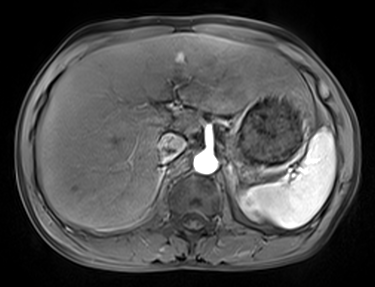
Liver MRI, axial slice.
Fat-suppressed T1, arterial phase.
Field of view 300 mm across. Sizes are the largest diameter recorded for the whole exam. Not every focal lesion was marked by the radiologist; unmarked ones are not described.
- Findings: This image shows a 12 mm segment II nodule. It is hyperenhancing in the arterial phase. 18 mm segment II nodule. It is about isointense to the liver in the arterial phase. This slice passes off its center. The radiologist also recorded arterial phase hyperenhancement, which is hard to see on this image.
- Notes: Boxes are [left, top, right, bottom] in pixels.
- Position: The 12 mm nodule in segment II lies within [175, 52, 186, 62]. The 18 mm nodule in segment II lies within [202, 56, 215, 67].
- Impression: Whole exam. The 12 mm nodule in segment II: LR-5, HCC by imaging. The 18 mm nodule in segment II: LR-5, HCC by imaging.